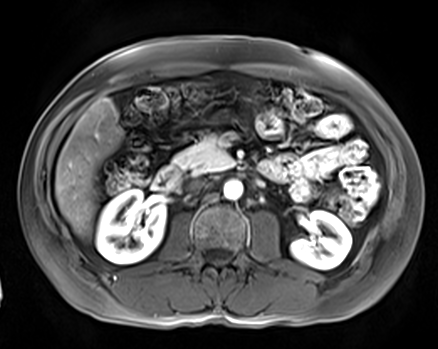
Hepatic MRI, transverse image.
T1 fat-sat after contrast, arterial phase.
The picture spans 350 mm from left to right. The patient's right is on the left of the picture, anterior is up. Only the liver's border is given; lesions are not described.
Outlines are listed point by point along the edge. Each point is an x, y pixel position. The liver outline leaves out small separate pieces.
The liver's border passes through 101,99 110,103 111,109 115,115 115,125 118,126 121,131 121,140 100,159 99,164 91,173 91,198 95,203 95,210 91,219 91,230 88,238 85,240 79,234 74,224 69,221 64,209 59,204 57,198 57,181 59,179 59,166 62,155 74,138 82,119.